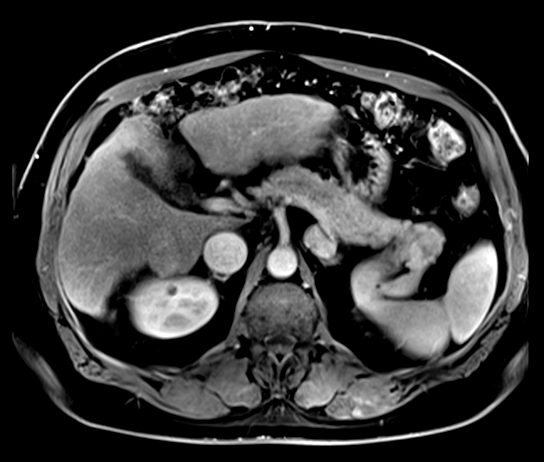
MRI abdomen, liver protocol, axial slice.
T1 fat-sat after contrast, portal venous phase.
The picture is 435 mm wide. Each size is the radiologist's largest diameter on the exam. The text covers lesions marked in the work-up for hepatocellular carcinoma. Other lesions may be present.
3.2 cm lesion in segment 6. It does not wash out in the portal venous phase and has a non-enhancing capsule.
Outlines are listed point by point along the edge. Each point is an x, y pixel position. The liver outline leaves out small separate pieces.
The outline of the lesion runs through 160,245 170,245 177,252 177,264 175,266 175,271 170,275 160,274 153,268 151,264 151,252 155,247.
The liver's border passes through 136,116 146,116 153,124 158,142 162,148 163,171 165,175 165,180 158,177 154,171 153,165 143,162 139,156 131,150 123,155 123,166 127,174 136,183 142,185 165,207 183,215 200,218 226,217 243,221 208,233 202,239 197,256 192,264 181,273 175,275 159,274 153,269 150,261 145,261 126,271 106,295 105,311 103,314 93,315 79,306 69,295 64,281 64,273 60,265 60,261 62,259 62,242 67,229 69,208 91,161 116,133 121,124 127,119 132,119. A separate part of the liver in this plane: 269,97 304,97 315,101 321,101 329,104 333,108 335,111 335,118 321,142 311,152 299,157 284,157 276,160 260,157 256,162 241,172 227,172 225,170 211,169 208,167 180,128 180,124 185,118 194,114 201,113 203,111 227,111 229,109 236,109 244,106 250,101 266,99.